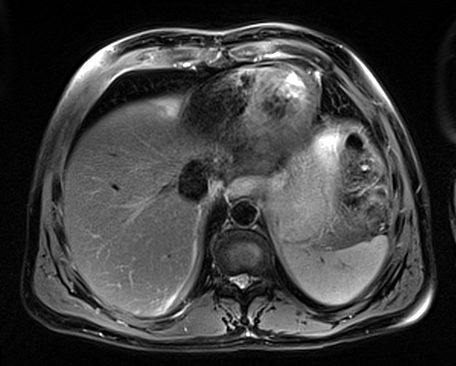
MRI of the liver, transverse image.
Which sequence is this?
T2 fat-sat.
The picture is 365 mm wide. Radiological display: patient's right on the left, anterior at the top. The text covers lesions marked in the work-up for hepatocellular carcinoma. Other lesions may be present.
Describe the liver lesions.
This patient had no HCC. No cirrhosis was recorded.
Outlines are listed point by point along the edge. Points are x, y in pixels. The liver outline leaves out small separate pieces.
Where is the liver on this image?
The liver's border passes through (143, 103) (154, 104) (165, 109) (165, 114) (170, 119) (176, 119) (203, 138) (217, 144) (229, 153) (232, 158) (232, 164) (219, 161) (217, 159) (194, 159) (188, 162) (180, 170) (177, 176) (177, 188) (184, 197) (195, 202) (195, 210) (192, 216) (191, 230) (189, 232) (188, 273) (186, 275) (186, 280) (171, 295) (169, 295) (168, 298) (157, 304) (154, 309) (134, 310) (121, 306) (113, 301) (84, 274) (79, 266) (64, 223) (65, 172) (73, 151) (104, 119) (125, 107).